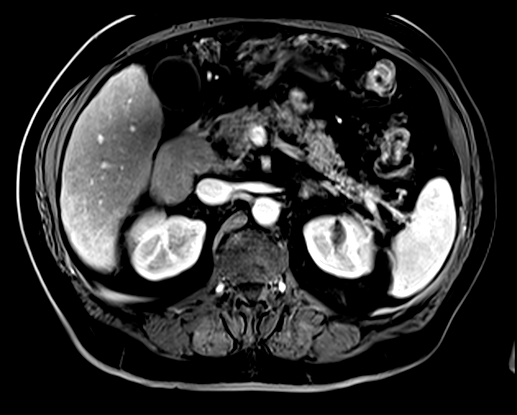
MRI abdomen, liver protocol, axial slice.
T1 fat-sat after contrast, portal venous phase.
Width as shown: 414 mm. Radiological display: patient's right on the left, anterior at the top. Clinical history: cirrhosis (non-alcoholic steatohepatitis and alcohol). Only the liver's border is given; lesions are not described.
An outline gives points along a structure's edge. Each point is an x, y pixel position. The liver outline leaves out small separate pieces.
The liver's border passes through (140, 66) (148, 89) (157, 99) (157, 106) (160, 109) (161, 116) (157, 137) (150, 153) (150, 161) (153, 164) (158, 159) (166, 144) (173, 139) (186, 134) (192, 134) (200, 141) (204, 141) (212, 149) (219, 164) (214, 168) (195, 173) (191, 177) (186, 187) (186, 191) (181, 196) (171, 201) (159, 198) (150, 188) (143, 189) (134, 200) (117, 229) (116, 264) (112, 270) (103, 270) (98, 266) (95, 266) (79, 248) (64, 217) (64, 168) (71, 149) (72, 138) (84, 113) (116, 76).